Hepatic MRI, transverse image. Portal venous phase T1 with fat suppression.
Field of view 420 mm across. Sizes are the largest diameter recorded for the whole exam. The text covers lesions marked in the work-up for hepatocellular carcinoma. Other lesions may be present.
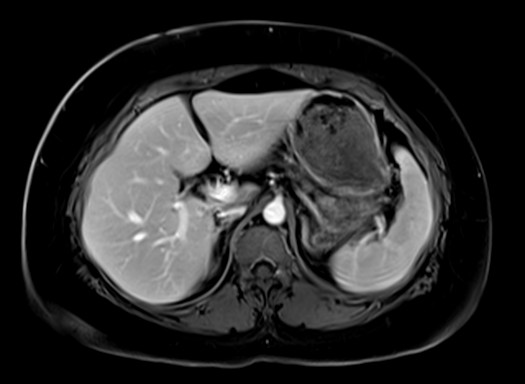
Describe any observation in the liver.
A 14 mm lesion in segment 5 is seen. It is about isointense to the liver in the portal venous phase.
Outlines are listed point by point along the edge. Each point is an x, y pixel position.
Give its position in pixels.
The outline of the lesion runs through 199,205 204,205 207,207 206,216 199,216 197,214 197,207.
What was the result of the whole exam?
With all sequences, the radiologist's category is LR-2 (probably benign). Final label: hemangioma.